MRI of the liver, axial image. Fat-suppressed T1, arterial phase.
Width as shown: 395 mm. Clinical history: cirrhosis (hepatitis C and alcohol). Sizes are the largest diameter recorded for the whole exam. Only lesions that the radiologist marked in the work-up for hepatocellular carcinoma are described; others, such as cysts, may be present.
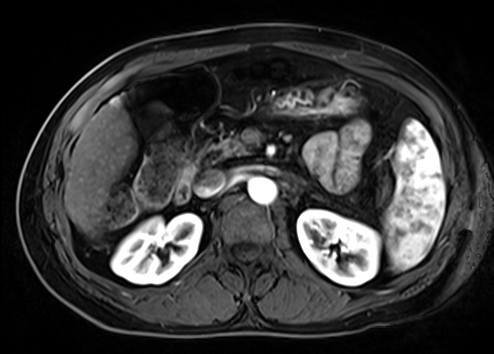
FINDINGS: This image shows a nodule of 12 mm in segment 5. It is hyperenhancing in the arterial phase.
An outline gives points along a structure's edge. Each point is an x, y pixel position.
The outline of the nodule runs through (114, 97) (119, 98) (119, 105) (112, 105) (110, 103).
Conclusion: On the whole exam it was read as LR-5 (definitely HCC). Diagnosed as hepatocellular carcinoma on imaging.